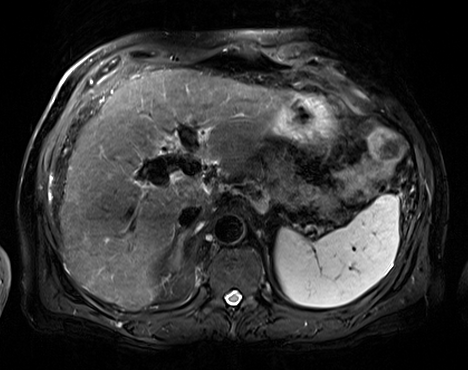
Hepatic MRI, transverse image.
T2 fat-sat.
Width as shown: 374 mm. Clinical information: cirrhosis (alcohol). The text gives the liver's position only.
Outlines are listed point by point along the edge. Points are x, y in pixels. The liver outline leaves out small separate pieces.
The outline of the liver runs through (166, 71) (182, 71) (207, 79) (230, 81) (254, 88) (286, 93) (287, 101) (264, 129) (259, 146) (255, 153) (239, 164) (231, 165) (224, 161) (211, 158) (202, 145) (203, 134) (196, 128) (184, 123) (175, 129) (163, 146) (140, 162) (130, 172) (127, 179) (137, 186) (145, 195) (150, 192) (165, 190) (171, 187) (177, 180) (185, 177) (199, 177) (207, 181) (209, 184) (209, 191) (204, 201) (189, 204) (177, 213) (176, 221) (178, 230) (171, 250) (161, 266) (162, 280) (158, 292) (156, 296) (144, 306) (135, 307) (97, 295) (78, 277) (70, 258) (67, 235) (66, 217) (68, 175) (73, 152) (76, 149) (78, 140) (89, 125) (105, 110) (118, 91) (139, 78) (155, 72).